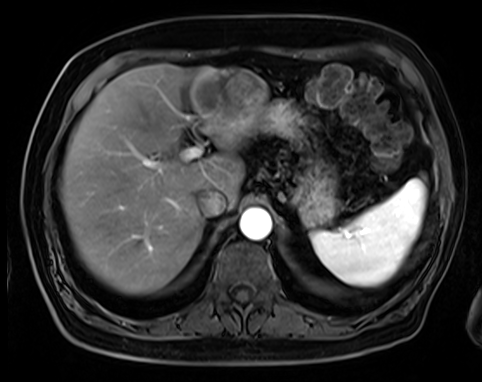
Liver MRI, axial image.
T1 fat-sat after contrast, arterial phase.
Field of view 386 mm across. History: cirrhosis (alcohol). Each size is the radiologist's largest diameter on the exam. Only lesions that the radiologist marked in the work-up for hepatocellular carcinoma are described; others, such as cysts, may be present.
Description: There is a 62 mm lesion in segments 2 and 3. It is darker than the liver in the arterial phase. Arterial phase hyperenhancement was recorded for this lesion but is not obvious on this image.
IMPRESSION: With all sequences, the radiologist's category is LR-5 (definitely HCC). HCC by imaging criteria.